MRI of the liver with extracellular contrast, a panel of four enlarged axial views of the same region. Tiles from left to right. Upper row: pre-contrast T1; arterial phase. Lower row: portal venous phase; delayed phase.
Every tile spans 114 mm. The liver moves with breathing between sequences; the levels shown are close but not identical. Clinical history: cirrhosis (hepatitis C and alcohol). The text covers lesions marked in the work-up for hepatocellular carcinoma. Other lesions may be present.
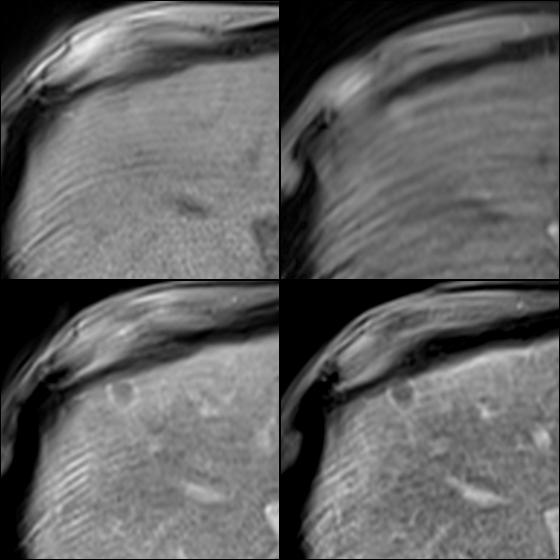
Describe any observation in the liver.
There is a 17 mm lesion in segment VIII. It enhances more than the liver in the arterial phase. It shows washout in the portal venous phase and has an enhancing capsule. It is darker than the liver in the delayed phase (washout). It has no correlate on pre-contrast T1.
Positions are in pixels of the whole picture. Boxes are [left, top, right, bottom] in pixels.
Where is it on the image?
Position of the lesion on the portal venous phase tile: [109, 380, 137, 410].
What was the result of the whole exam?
17 mm lesion in segment VIII. LR-5 (definitely HCC). Diagnosed as hepatocellular carcinoma on imaging.